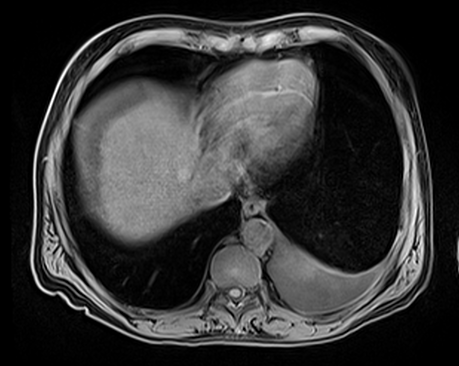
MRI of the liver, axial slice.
Unenhanced T1 fat-sat.
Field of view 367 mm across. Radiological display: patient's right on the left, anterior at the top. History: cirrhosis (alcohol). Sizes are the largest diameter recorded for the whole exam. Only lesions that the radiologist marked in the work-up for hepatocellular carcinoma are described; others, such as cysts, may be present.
This image shows a 1.6 cm segment VIII lesion. It has high signal on pre-contrast T1.
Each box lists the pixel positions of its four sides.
Position of the lesion: left=178, top=169, right=190, bottom=181. Reading of the full exam: LR-5 (definitely HCC). Diagnosed as hepatocellular carcinoma on imaging.